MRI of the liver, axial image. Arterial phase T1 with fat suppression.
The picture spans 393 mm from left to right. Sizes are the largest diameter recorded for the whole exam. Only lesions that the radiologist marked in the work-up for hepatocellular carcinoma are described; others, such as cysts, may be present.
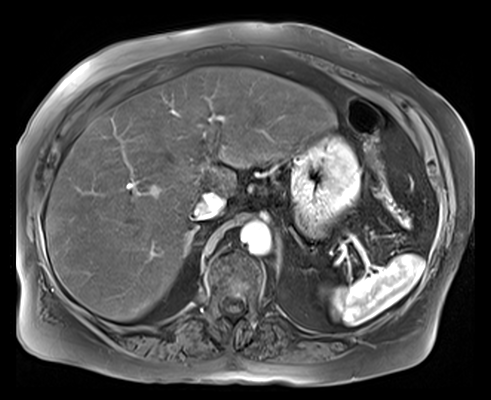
Observation of 13 mm in segment VIII. It shows arterial phase hyperenhancement.